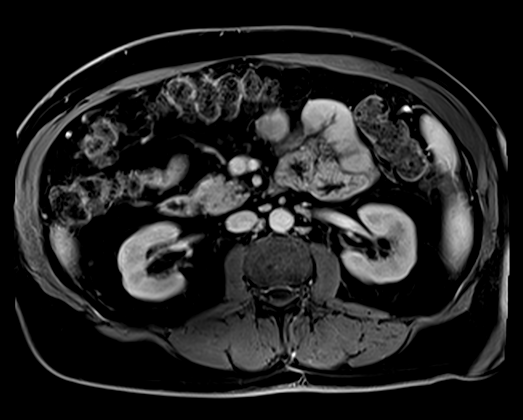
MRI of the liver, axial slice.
Portal venous phase T1 with fat suppression.
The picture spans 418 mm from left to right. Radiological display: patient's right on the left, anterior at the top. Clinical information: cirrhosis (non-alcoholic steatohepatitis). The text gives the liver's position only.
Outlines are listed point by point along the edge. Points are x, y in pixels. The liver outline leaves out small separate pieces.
The liver's border passes through 56,228 65,229 65,234 70,244 70,260 67,263 63,260 56,244.